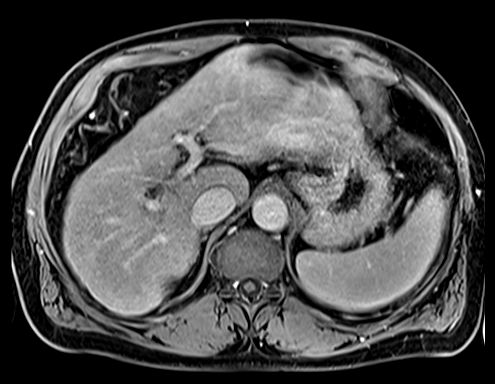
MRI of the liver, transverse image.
Fat-suppressed T1, portal venous phase.
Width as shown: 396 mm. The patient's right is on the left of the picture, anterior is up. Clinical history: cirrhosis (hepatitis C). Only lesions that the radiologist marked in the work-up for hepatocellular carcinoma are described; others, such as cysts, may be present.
Findings: A 2.1 cm segment 6 lesion is seen. It shows subtle washout in the portal venous phase.
IMPRESSION: On the whole exam it was read as LR-5, definitely HCC. Biopsy showed well differentiated hepatocellular carcinoma.